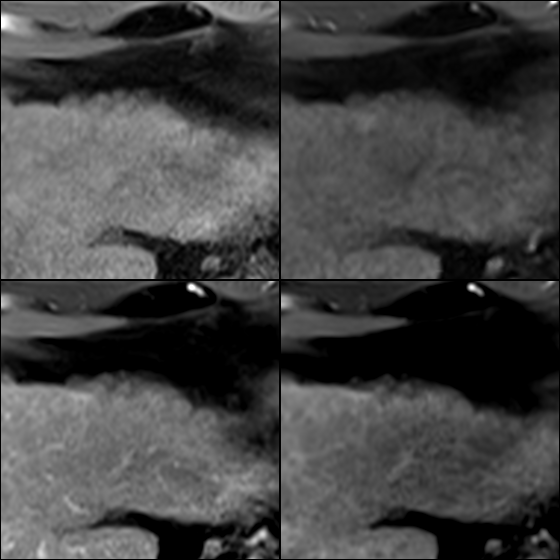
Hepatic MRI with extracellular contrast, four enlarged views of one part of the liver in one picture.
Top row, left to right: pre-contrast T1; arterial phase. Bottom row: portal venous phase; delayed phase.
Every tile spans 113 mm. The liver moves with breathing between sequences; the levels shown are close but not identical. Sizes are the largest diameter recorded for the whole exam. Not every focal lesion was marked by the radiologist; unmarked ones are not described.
Description: This image shows a 1.0 cm segment II lesion. It shows arterial phase hyperenhancement. It has no correlate on pre-contrast T1, in the portal venous phase or in the delayed phase. Seen only after contrast and without washout or capsule, it fits nodule-like arterial phase hyperenhancement (NAPH).
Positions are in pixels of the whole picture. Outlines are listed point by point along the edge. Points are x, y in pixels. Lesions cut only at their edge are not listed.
Outline of the lesion on the arterial phase tile: (359, 114) (374, 116) (368, 130) (362, 130) (356, 123).
IMPRESSION: 1.0 cm segment II lesion. Major LI-RADS features recorded: arterial phase hyperenhancement. LI-RADS category LR-3 (intermediate probability of malignancy). The radiologist's working diagnosis was a dysplastic nodule.